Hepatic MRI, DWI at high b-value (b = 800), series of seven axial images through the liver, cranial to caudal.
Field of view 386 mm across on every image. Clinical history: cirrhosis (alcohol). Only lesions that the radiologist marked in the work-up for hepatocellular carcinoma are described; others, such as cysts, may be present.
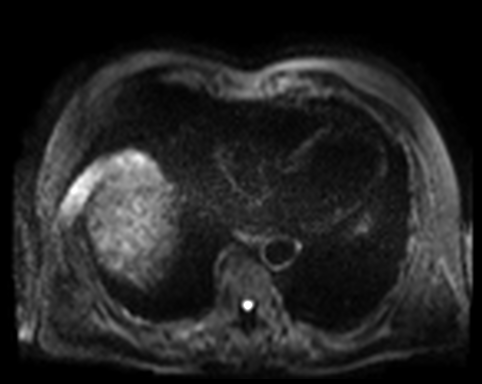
(1/7)
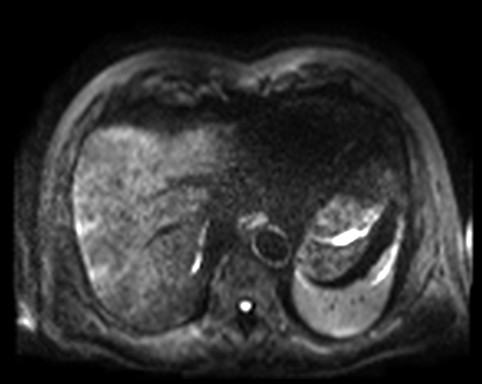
(2/7)
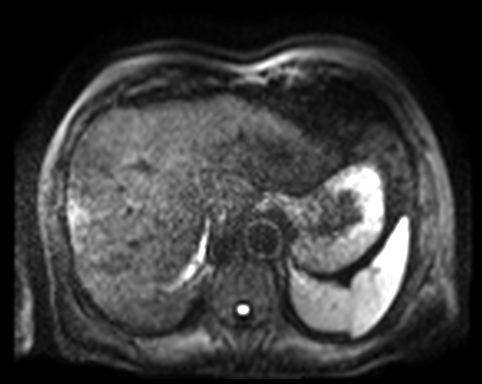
(3/7)
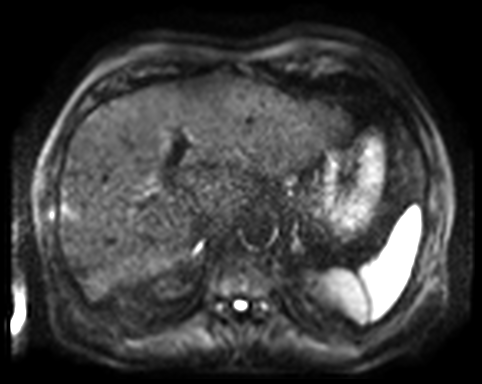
(4/7)
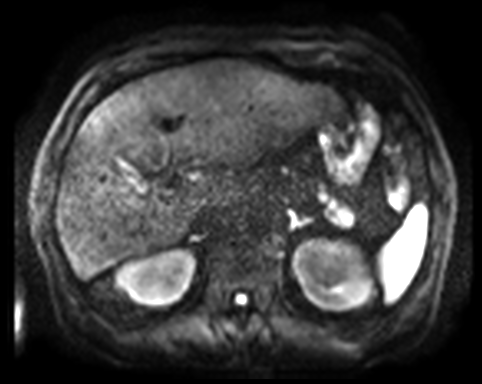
(5/7)
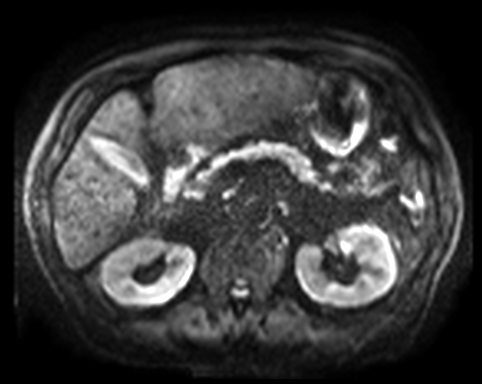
(6/7)
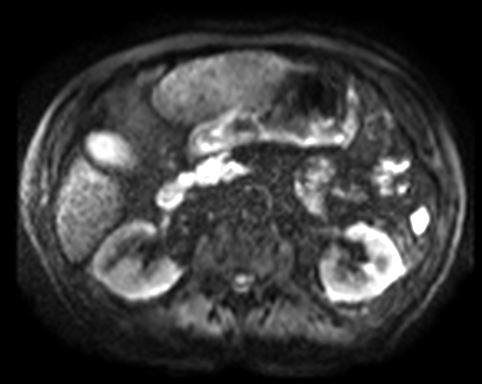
(7/7)
No hepatocellular carcinoma was diagnosed in this patient.